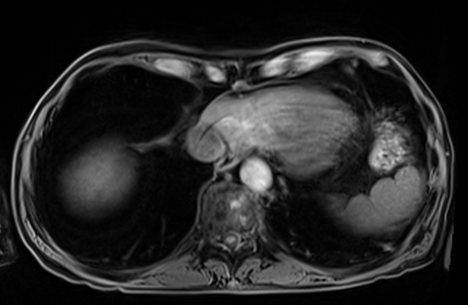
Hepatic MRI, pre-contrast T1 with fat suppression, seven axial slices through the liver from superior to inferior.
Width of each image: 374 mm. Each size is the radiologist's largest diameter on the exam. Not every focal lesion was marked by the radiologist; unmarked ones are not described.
1.
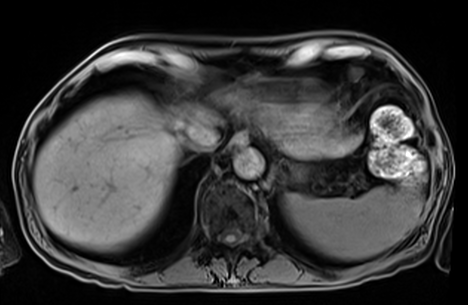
2.
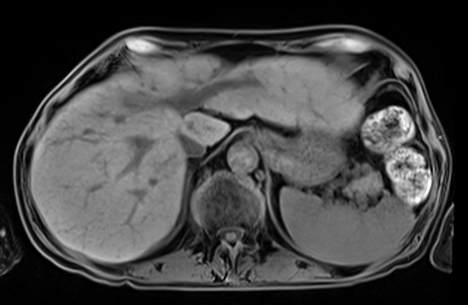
3.
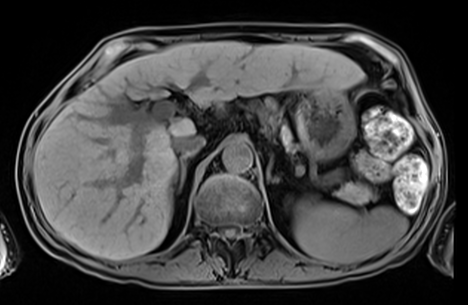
4.
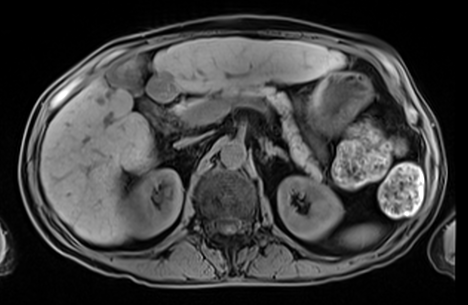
5. A 26 mm segment III nodule is darker than the liver on pre-contrast T1.
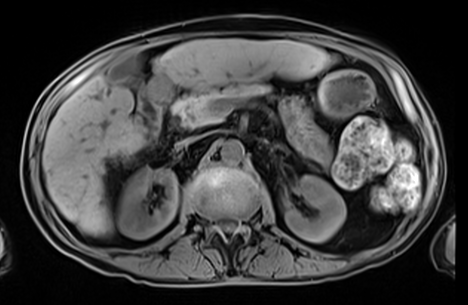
6. The 26 mm nodule in segment III is seen again. A nodule of 12 mm in segment III is darker than the liver on pre-contrast T1.
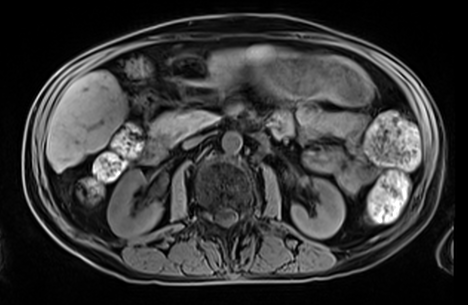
7.
Marked on the whole exam (two): 26 mm segment III nodule, LR-5, biopsy-proven HCC; nodule of 12 mm in segment III, LR-4, presumed dysplastic nodule. Single tumor, early stage by the Barcelona criteria. Background: cirrhosis. Background liver as recorded for the exam: extensive cirrhotic distortion and a nodular contour.